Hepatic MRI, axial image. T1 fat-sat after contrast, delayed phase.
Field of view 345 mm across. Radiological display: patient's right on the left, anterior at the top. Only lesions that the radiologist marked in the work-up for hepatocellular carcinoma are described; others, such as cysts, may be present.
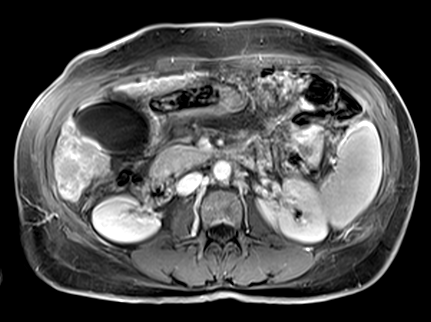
This image shows an observation of 21 mm in segment 6. It shows washout in the delayed phase. There is an observation of 18 mm in segment 6. It shows washout in the delayed phase.